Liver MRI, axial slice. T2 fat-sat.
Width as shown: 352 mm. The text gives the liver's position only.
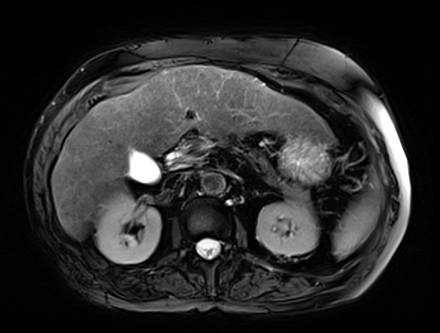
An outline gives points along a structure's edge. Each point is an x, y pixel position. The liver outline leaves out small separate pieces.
The liver's border passes through (180, 66) (211, 66) (221, 70) (241, 72) (251, 77) (267, 89) (301, 104) (319, 116) (319, 118) (322, 119) (332, 131) (334, 141) (318, 140) (310, 135) (286, 129) (255, 129) (245, 130) (232, 135) (212, 135) (202, 126) (194, 126) (182, 132) (162, 152) (147, 152) (129, 144) (127, 146) (126, 153) (126, 170) (123, 176) (95, 205) (86, 222) (83, 237) (81, 239) (75, 237) (60, 219) (55, 209) (54, 197) (52, 195) (52, 173) (71, 134) (89, 112) (98, 104) (132, 92) (138, 87) (146, 84) (156, 75).